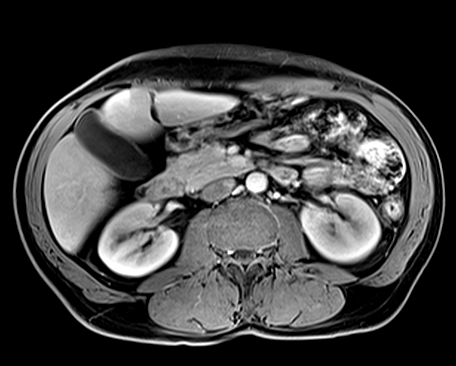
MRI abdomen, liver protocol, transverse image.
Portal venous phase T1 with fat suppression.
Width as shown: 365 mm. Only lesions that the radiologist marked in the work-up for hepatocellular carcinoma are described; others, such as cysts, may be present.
- Impression: This patient had no HCC. Chronic liver disease without cirrhosis.
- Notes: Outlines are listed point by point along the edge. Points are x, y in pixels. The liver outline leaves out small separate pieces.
Liver outline: (69, 135) (73, 137) (77, 148) (111, 179) (108, 183) (107, 190) (107, 193) (111, 197) (108, 205) (92, 222) (75, 251) (69, 251) (63, 245) (54, 230) (48, 213) (47, 193) (45, 191) (45, 177) (50, 163) (50, 156). Another part of it: (175, 92) (191, 93) (193, 95) (219, 96) (221, 98) (232, 98) (236, 101) (218, 113) (190, 120) (188, 122) (172, 123) (168, 125) (161, 120) (155, 100) (157, 98) (157, 93). Another part of it: (132, 90) (140, 90) (148, 93) (148, 117) (156, 125) (148, 135) (142, 138) (129, 135) (117, 126) (109, 123) (103, 112) (103, 109) (108, 102) (120, 93) (130, 92).